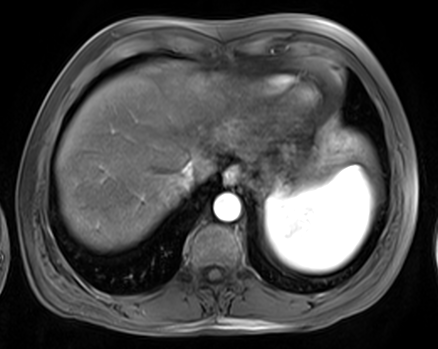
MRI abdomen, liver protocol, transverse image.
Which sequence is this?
Arterial phase T1 with fat suppression.
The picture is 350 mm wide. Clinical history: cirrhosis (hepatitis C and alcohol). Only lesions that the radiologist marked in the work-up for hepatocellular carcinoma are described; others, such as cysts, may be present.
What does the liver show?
This image shows a lesion of 32 mm in segment 7. It is hyperenhancing in the arterial phase.
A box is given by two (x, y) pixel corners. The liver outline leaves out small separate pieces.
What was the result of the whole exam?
On the whole exam it was read as LR-5, definitely HCC. Biopsy: moderately differentiated hepatocellular carcinoma.
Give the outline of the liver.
Bounding box of the liver: (59, 64)-(303, 251).